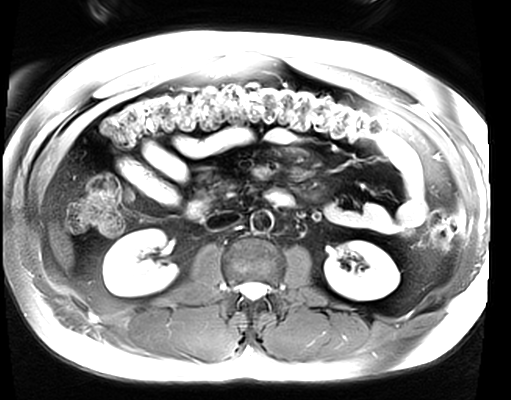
MRI of the liver, transverse image.
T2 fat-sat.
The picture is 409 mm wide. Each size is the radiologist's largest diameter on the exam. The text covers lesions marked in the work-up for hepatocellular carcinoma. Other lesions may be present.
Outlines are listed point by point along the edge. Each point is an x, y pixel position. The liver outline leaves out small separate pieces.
The outline of the liver runs through 52,224 56,224 66,232 66,236 74,253 74,265 69,270 65,270 62,267 62,263 59,260 51,240 50,226.